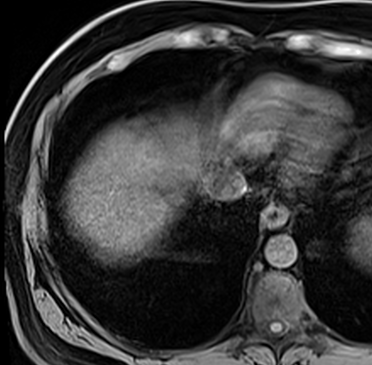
Liver MRI with extracellular contrast, four matched axial images.
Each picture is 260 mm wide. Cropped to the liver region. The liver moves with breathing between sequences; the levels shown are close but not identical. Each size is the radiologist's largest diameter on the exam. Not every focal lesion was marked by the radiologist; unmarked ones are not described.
Image 1: Unenhanced T1 fat-sat. The 14 mm segment VIII lesion is not visible on pre-contrast T1.
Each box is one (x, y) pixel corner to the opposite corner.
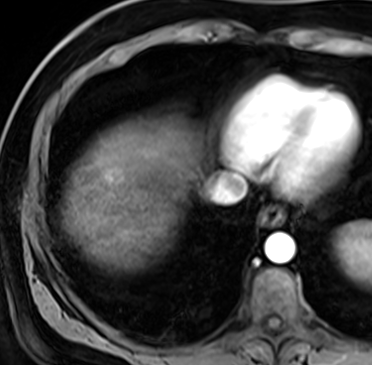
Image 2: T1 fat-sat after contrast, arterial phase. The lesion is hyperenhancing in the arterial phase. Bounding box of the lesion: (107, 170) to (123, 181).
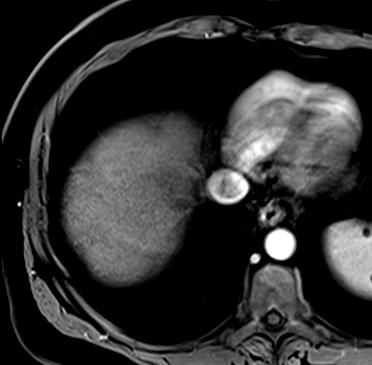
Image 3: Portal venous phase T1 with fat suppression. The lesion is not visible in the portal venous phase.
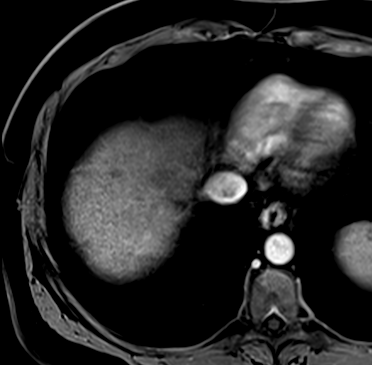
Image 4: Delayed phase T1 with fat suppression. The lesion shows washout in the delayed phase. Bounding box of the lesion: (112, 169) to (123, 177).
Summary: 14 mm segment VIII lesion. Major LI-RADS features recorded: arterial phase hyperenhancement and washout. LR-4, probably HCC. The major features alone would give LR-5; the radiologist chose one step lower. Recorded as a presumed dysplastic nodule; not diagnosed as HCC.